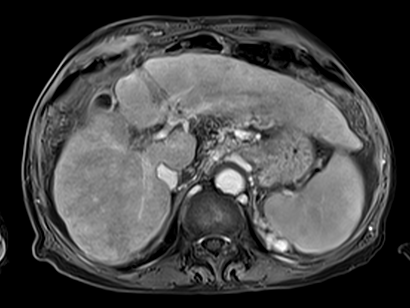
MRI abdomen, liver protocol, transverse image.
Delayed phase T1 with fat suppression.
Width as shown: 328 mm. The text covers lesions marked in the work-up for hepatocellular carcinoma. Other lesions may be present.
This image shows a 13 mm nodule in segment 7. It shows subtle washout in the delayed phase.
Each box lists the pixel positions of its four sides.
The nodule lies within left=89, top=219, right=99, bottom=226.